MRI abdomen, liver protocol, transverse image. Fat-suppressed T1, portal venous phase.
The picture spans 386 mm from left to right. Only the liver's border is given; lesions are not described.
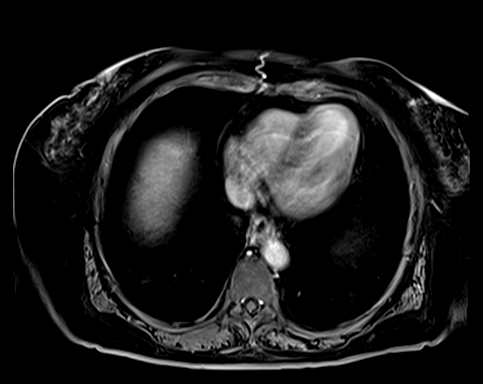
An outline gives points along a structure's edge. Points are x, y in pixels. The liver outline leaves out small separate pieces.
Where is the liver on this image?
The outline of the liver runs through (172, 139) (178, 139) (187, 148) (187, 165) (184, 169) (183, 187) (178, 201) (166, 223) (156, 230) (149, 230) (142, 223) (139, 215) (138, 190) (141, 175) (147, 158) (154, 148) (163, 142) (170, 141).